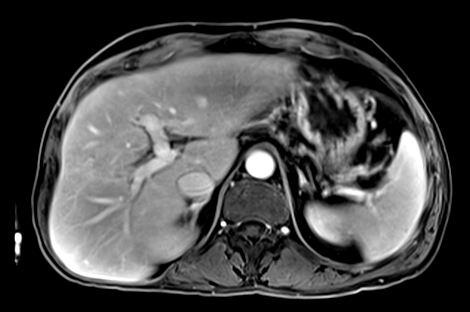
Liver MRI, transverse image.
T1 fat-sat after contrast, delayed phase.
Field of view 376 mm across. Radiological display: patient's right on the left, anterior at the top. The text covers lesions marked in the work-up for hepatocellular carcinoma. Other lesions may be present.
{"impression": "This patient had no HCC. Background: cirrhosis."}